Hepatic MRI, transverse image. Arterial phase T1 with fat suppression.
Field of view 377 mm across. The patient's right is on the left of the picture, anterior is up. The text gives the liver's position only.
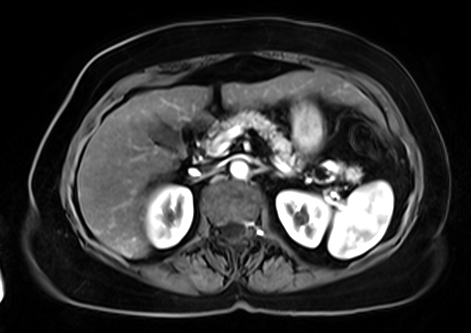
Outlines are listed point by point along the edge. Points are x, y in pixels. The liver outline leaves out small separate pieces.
The liver's border passes through 176,88 209,89 209,100 201,109 198,120 183,122 177,129 165,120 156,110 154,112 153,119 148,127 149,136 155,144 171,149 174,152 174,168 172,171 156,173 148,178 141,203 141,230 147,242 148,250 143,254 129,254 118,250 101,238 89,224 81,200 79,185 83,162 90,143 111,116 124,109 132,101 142,95. A separate part of the liver in this plane: 306,72 330,75 351,86 378,110 384,119 385,126 367,116 357,102 345,102 336,94 324,96 319,90 311,90 305,94 299,95 281,95 271,101 240,100 224,105 223,87 229,87 235,84 253,87 273,82 286,76.